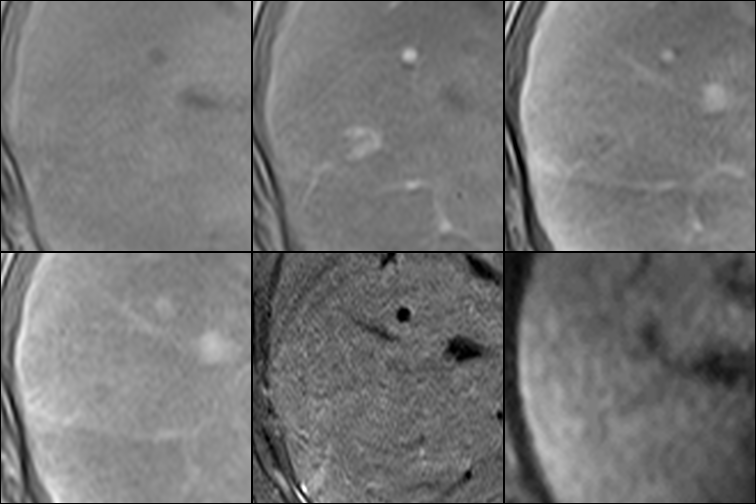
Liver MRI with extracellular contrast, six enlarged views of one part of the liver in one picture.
Tiles from left to right. Upper row: pre-contrast T1; arterial phase; portal venous phase. Lower row: delayed phase; fat-suppressed T2; high-b DWI.
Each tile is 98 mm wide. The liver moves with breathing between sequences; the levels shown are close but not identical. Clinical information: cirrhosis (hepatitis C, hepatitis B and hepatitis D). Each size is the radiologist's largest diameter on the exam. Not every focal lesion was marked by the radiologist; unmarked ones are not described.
This image shows a nodule of 18 mm in segment 7. It is hyperenhancing in the arterial phase. It is partly darker than the liver in the portal venous phase (subtle washout). It is partly darker than the liver in the delayed phase (subtle washout). It is not visible on pre-contrast T1, on T2 or on high b-value diffusion. The radiologist also recorded an enhancing capsule. Major LI-RADS features recorded: arterial phase hyperenhancement, washout and an enhancing capsule. LI-RADS category LR-5 (definitely HCC). Diagnosed as hepatocellular carcinoma on imaging.